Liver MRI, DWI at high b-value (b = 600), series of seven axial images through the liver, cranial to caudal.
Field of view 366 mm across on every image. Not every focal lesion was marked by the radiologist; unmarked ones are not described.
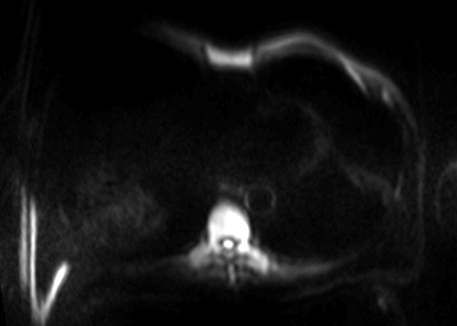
Image 1 of 7
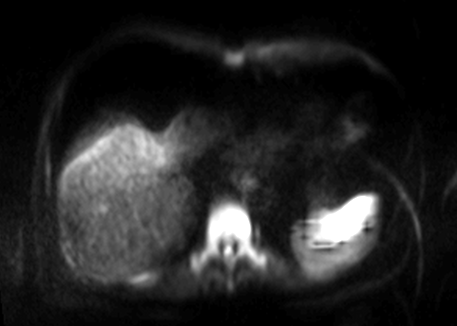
Image 2 of 7
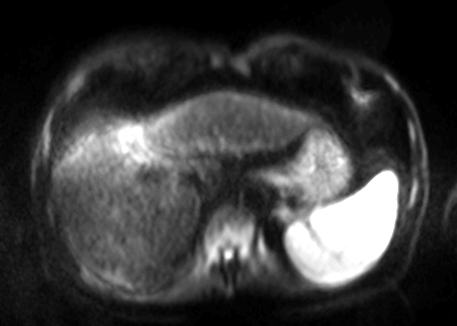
Image 3 of 7
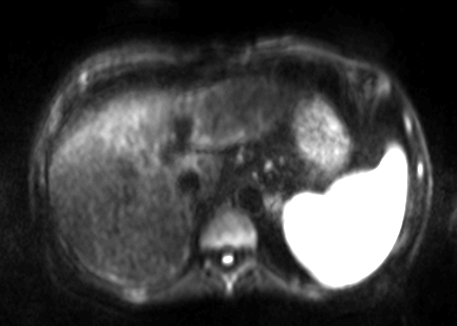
Image 4 of 7
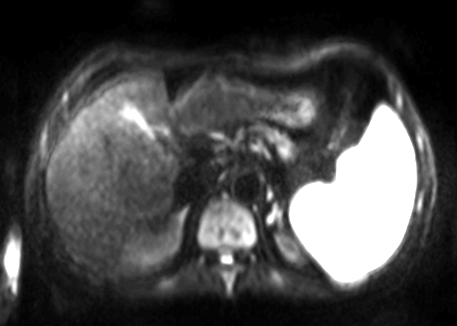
Image 5 of 7
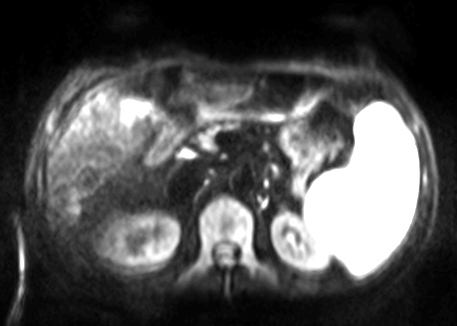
Image 6 of 7
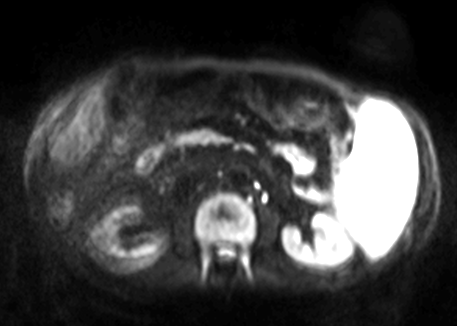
Image 7 of 7
IMPRESSION: This patient had no HCC. The liver is cirrhotic.